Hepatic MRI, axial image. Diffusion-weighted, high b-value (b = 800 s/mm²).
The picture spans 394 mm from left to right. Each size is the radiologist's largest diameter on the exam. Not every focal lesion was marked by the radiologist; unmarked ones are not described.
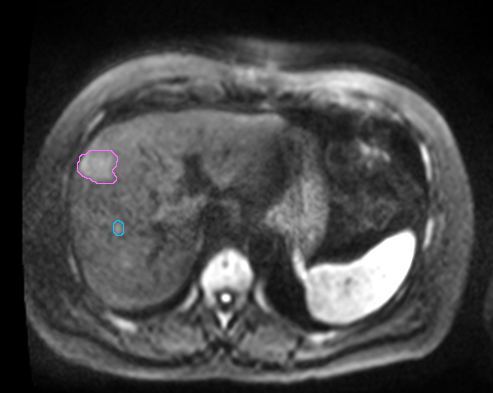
- Findings: There is a lesion of 35 mm in segment 8. It has high signal on high b-value diffusion. This image shows a 9 mm segment 8 lesion. It is hyperintense on high b-value diffusion.
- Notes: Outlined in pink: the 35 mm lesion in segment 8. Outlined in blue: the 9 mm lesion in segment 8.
- Impression: Whole exam. The 35 mm lesion in segment 8: LR-5, biopsy-proven HCC. The 9 mm lesion in segment 8: LR-4, presumed dysplastic nodule.